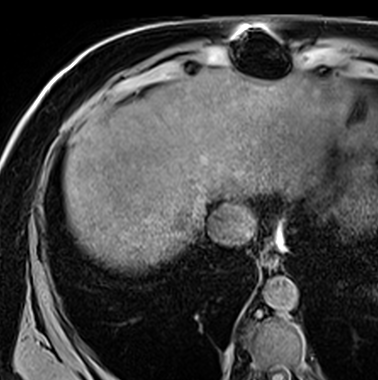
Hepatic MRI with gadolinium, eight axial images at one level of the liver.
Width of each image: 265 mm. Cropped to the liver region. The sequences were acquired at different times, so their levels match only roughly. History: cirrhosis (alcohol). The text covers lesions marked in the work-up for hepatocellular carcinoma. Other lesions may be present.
Image 1: Fat-suppressed T1 before contrast.
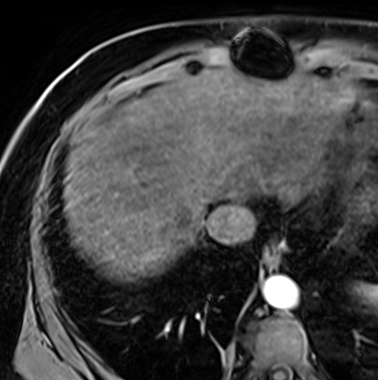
Image 2: First of three arterial acquisitions.
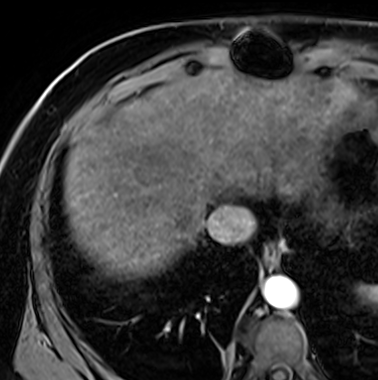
Image 3: Second of three arterial acquisitions.
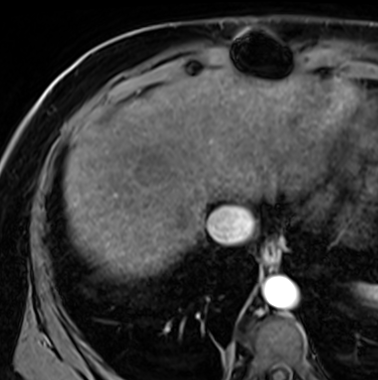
Image 4: Arterial phase, third of three in one breath-hold.
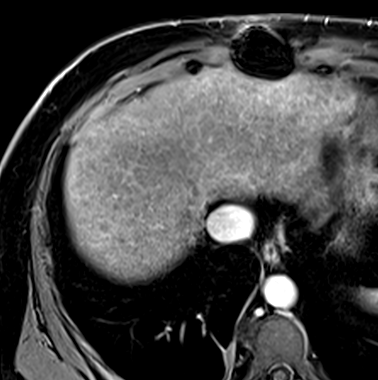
Image 5: T1 fat-sat after contrast, portal venous phase.
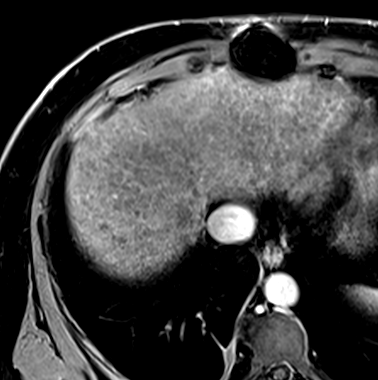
Image 6: Delayed phase T1 with fat suppression.
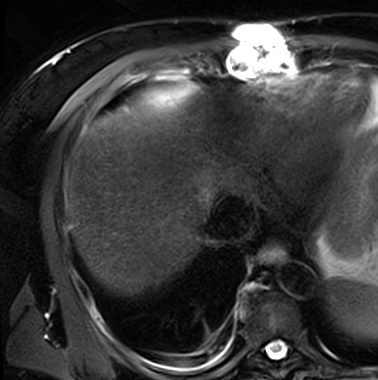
Image 7: T2 fat-sat.
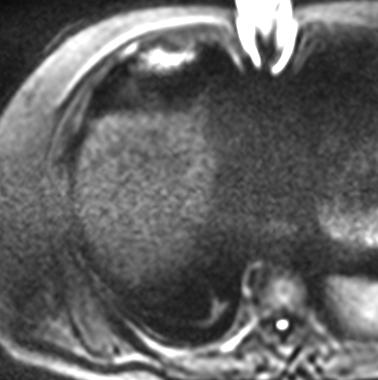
Image 8: Diffusion-weighted, high b-value (b = 800).
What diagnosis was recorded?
No HCC was found on this exam.